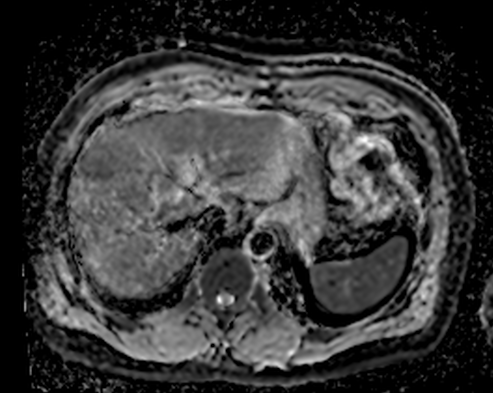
Hepatic MRI, axial image.
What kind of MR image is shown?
Apparent diffusion coefficient map.
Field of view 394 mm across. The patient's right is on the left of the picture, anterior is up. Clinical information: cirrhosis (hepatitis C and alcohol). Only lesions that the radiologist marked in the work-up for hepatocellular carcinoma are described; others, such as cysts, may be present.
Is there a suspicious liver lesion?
There is a 35 mm lesion in segment VIII. It can be seen on the ADC map.
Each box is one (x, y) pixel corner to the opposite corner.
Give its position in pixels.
Position of the lesion: (78, 148) to (113, 180).
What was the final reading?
Reading of the full exam: LR-5 (definitely HCC). Biopsy: well differentiated hepatocellular carcinoma.